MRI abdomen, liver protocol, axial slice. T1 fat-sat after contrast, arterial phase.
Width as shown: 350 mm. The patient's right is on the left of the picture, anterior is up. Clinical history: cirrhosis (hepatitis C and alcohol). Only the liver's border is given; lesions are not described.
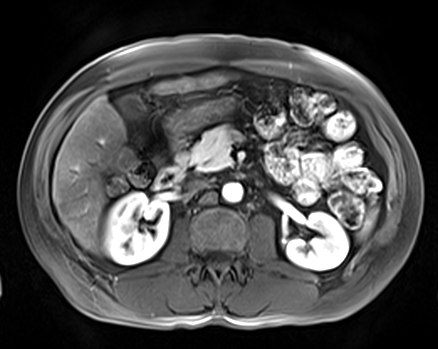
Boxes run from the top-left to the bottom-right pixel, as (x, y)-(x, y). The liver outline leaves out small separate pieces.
The liver lies within (55, 99)-(125, 247). Another part of it: (156, 77)-(224, 91).